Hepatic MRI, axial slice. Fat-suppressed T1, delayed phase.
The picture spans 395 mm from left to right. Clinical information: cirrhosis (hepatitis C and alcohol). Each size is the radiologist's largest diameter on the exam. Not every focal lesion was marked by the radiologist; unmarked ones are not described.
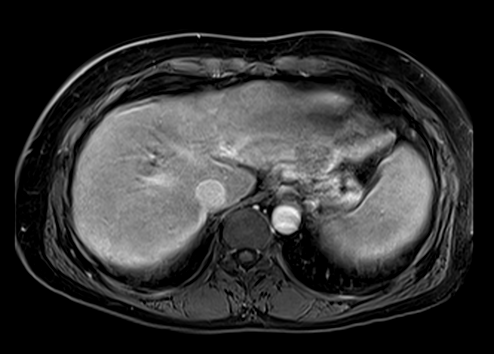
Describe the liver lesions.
This image shows a 37 mm observation in segment II. It shows subtle washout in the delayed phase.
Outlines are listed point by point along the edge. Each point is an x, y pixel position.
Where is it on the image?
Outline of the observation: 307,141 314,141 327,145 333,151 333,162 326,171 317,175 304,175 297,171 295,167 295,152 298,145.
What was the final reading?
With all sequences, the radiologist's category is LR-5, definitely HCC. HCC by imaging criteria.